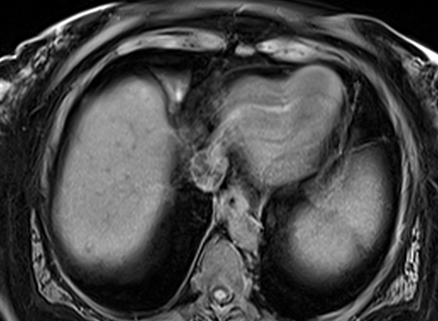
Hepatic MRI with gadolinium, seven axial images at one level of the liver.
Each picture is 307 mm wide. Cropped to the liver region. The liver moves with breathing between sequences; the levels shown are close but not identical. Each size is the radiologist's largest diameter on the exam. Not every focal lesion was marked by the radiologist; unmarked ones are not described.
1. Pre-contrast T1 with fat suppression. A lesion of 12 mm in segment VII has low signal on pre-contrast T1.
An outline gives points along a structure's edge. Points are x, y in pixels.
The outline of the lesion runs through 88,240 91,240 93,244 93,249 88,254 86,253 86,242.
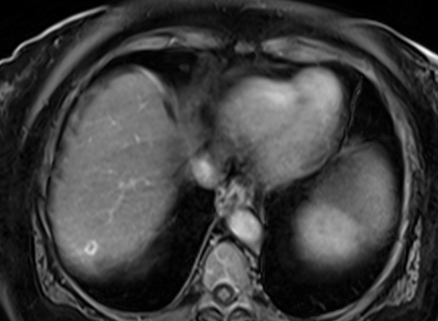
2. Arterial phase T1 with fat suppression. The lesion shows arterial phase hyperenhancement. Outline of the lesion: 91,241 94,241 96,244 93,255 90,255 85,250.
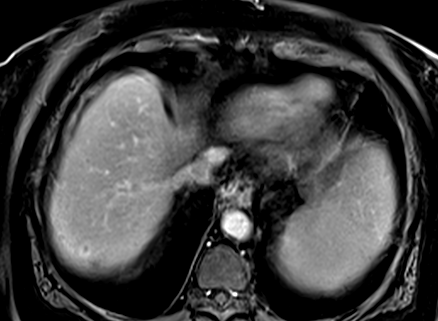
3. Portal venous phase T1 with fat suppression. The lesion does not wash out in the portal venous phase and is bordered by an enhancing capsule. Outline of the lesion: 83,243 86,243 90,247 88,255 81,254 81,246.
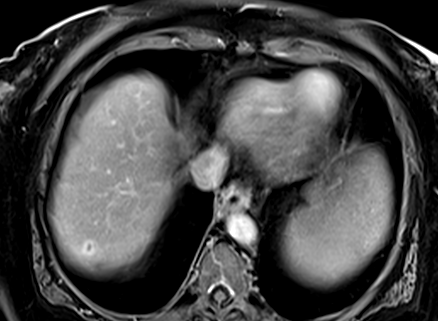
4. Delayed phase T1 with fat suppression. The lesion stays brighter than the liver in the delayed phase (no washout) and has an enhancing capsule. The outline of the lesion runs through 86,240 88,240 93,247 93,252 86,256 82,251.
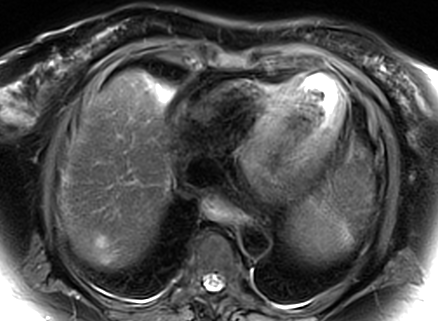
5. T2 fat-sat. The lesion is hyperintense on T2. The outline of the lesion runs through 99,237 105,237 106,239 105,245 102,248 97,247 97,239.
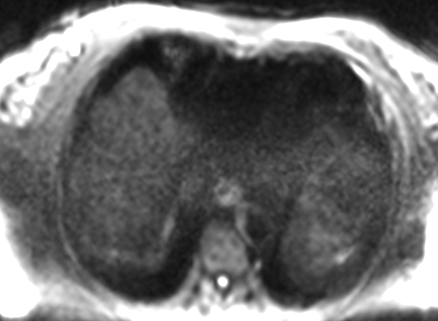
6. DWI at high b-value (b = 800 s/mm²). The lesion cannot be told from the liver on high b-value diffusion.
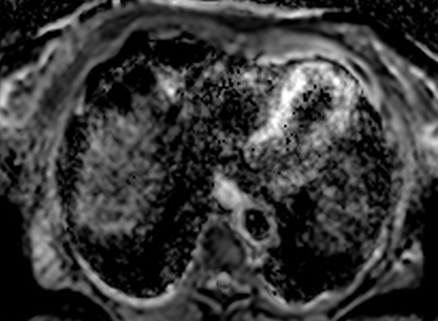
7. ADC map. The lesion is not visible on the ADC map.
No restricted diffusion is seen. Major LI-RADS features recorded: arterial phase hyperenhancement and an enhancing capsule. LI-RADS LR-4. The radiologist's working diagnosis was a dysplastic nodule.